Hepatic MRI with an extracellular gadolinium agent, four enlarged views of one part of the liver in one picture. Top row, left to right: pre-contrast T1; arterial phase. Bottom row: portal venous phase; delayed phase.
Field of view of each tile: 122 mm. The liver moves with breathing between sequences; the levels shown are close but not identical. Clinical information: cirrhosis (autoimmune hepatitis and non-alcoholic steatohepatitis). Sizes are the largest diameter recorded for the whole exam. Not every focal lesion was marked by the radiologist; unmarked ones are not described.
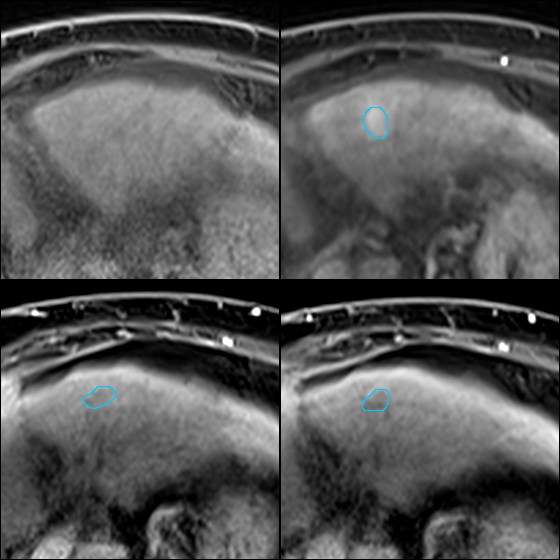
{"findings": "There is an 18 mm nodule in segment 3. It is hyperenhancing in the arterial phase. It has nearly the same signal as the liver in the portal venous phase. It washes out in the delayed phase and has no enhancing capsule. It is not visible on pre-contrast T1. These views pass off its widest part.",
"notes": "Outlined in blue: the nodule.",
"impression": "Nodule of 18 mm in segment 3. Major LI-RADS features recorded: arterial phase hyperenhancement and washout. LI-RADS category LR-5 (definitely HCC). Diagnosed as hepatocellular carcinoma on imaging."}